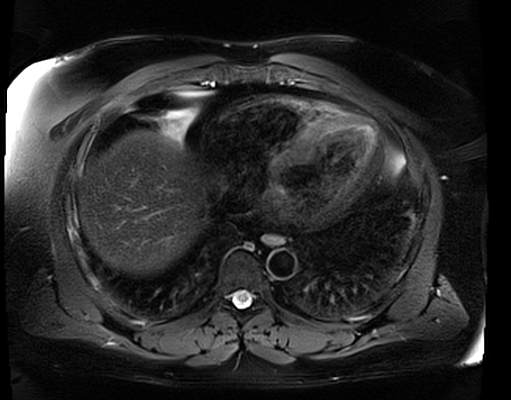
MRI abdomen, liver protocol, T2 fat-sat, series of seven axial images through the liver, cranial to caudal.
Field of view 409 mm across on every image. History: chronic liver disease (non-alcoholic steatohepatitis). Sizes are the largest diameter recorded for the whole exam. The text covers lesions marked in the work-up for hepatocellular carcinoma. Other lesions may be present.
(1/7)
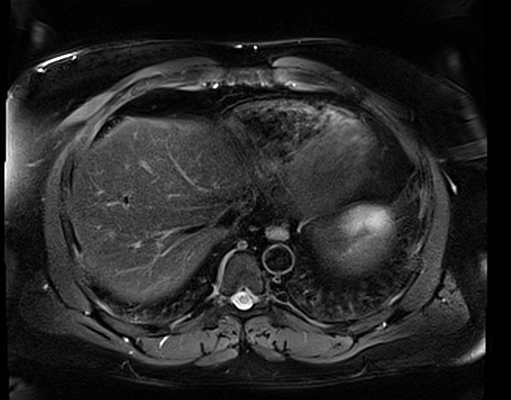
(2/7)
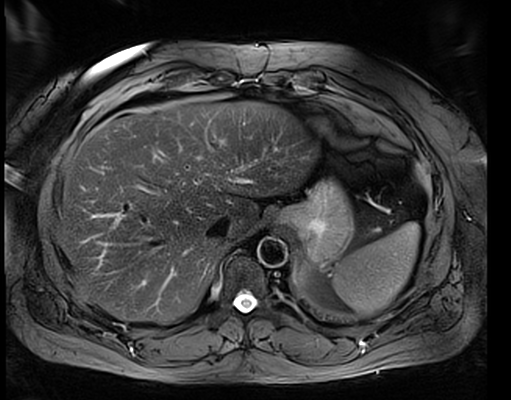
(3/7)
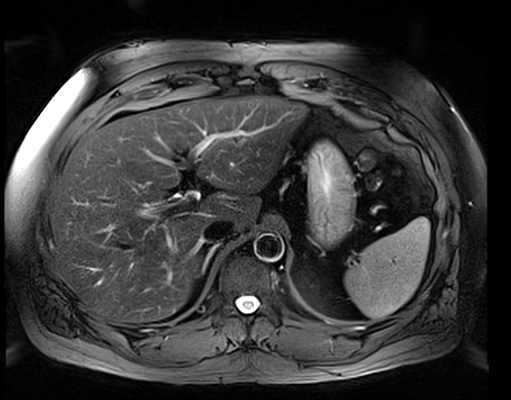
(4/7)
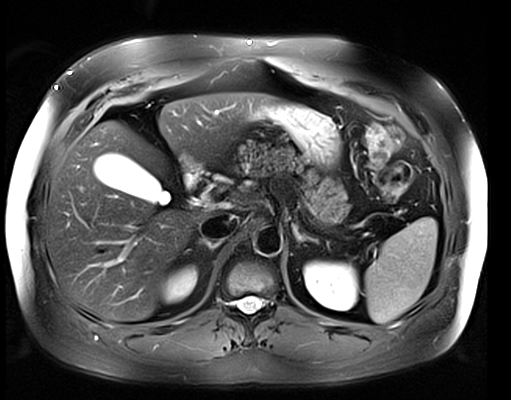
(5/7)
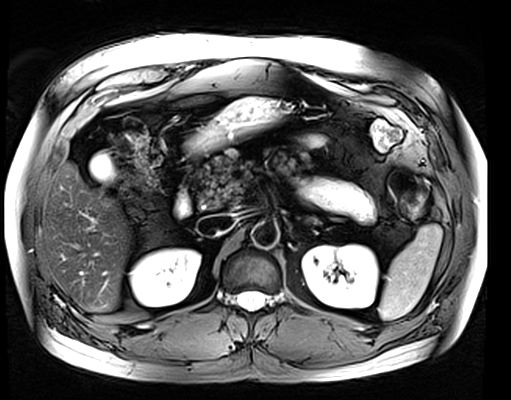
(6/7)
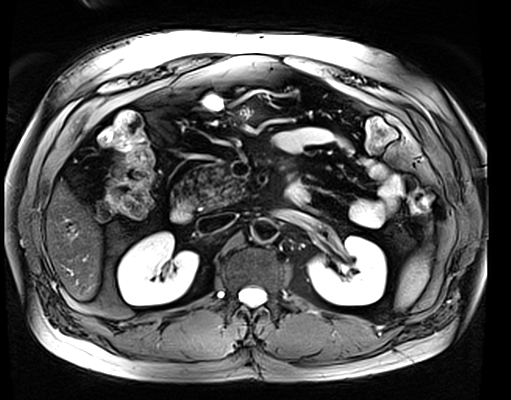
(7/7)
Impression: This patient had no HCC.